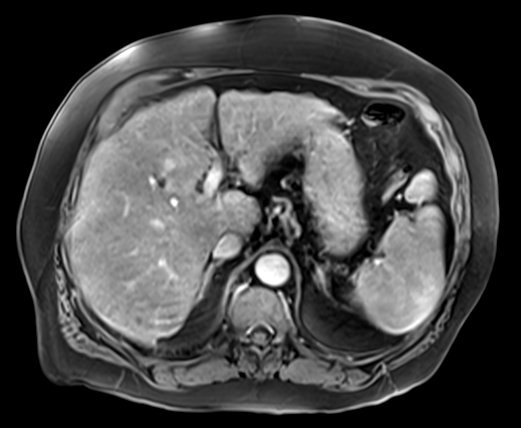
MRI abdomen, liver protocol, axial image.
Fat-suppressed T1, portal venous phase.
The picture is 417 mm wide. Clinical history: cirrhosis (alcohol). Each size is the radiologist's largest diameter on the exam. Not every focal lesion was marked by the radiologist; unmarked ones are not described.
Observation of 15 mm in segment IV. It stays brighter than the liver in the portal venous phase (no washout) and shows no capsule. This slice passes off its center. With all sequences, the radiologist's category is LR-4, probably HCC. The radiologist's working diagnosis was a dysplastic nodule.